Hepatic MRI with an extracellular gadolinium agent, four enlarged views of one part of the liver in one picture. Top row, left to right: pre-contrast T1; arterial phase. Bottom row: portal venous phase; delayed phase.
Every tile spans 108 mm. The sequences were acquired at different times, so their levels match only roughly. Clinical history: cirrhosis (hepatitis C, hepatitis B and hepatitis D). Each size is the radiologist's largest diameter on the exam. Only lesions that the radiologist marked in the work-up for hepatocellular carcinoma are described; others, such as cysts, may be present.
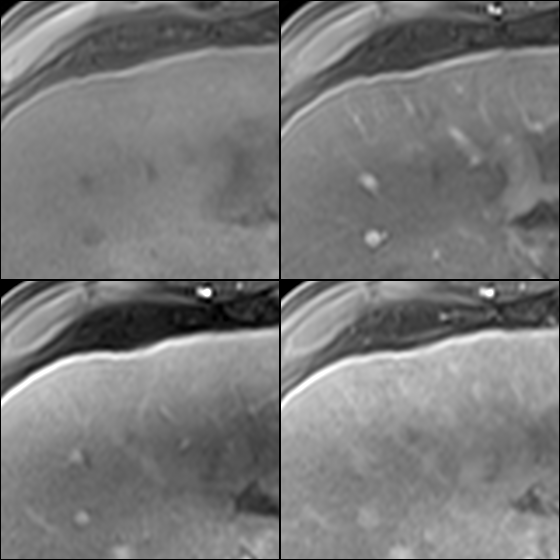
A 12 mm observation in segment 4 is seen. It is about isointense to the liver in the arterial phase. It shows washout in the portal venous phase. It shows washout in the delayed phase. It is not visible on pre-contrast T1. The radiologist also recorded an enhancing capsule. Arterial phase hyperenhancement was recorded for this lesion but is not obvious on these views.
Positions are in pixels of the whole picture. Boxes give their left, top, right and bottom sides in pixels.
On the delayed phase tile, the observation lies within left=403, top=425, right=423, bottom=448. Major LI-RADS features recorded: arterial phase hyperenhancement, washout and an enhancing capsule. LI-RADS LR-5. HCC by imaging criteria.